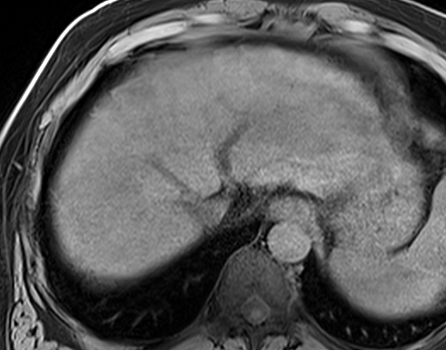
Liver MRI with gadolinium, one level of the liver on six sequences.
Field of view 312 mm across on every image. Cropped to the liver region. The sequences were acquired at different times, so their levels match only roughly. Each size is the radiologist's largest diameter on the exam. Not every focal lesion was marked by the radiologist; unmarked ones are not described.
(1/6) Pre-contrast T1 with fat suppression. An observation of 1.5 cm in segment 8 is slightly brighter than the liver on pre-contrast T1.
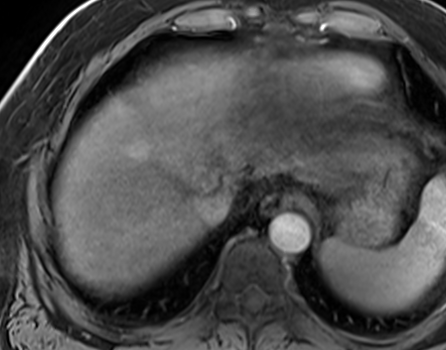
(2/6) Fat-suppressed T1, arterial phase. The observation shows arterial phase hyperenhancement.
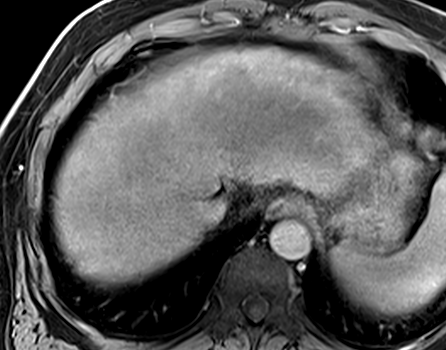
(3/6) Fat-suppressed T1, portal venous phase. The observation is not visible in the portal venous phase.
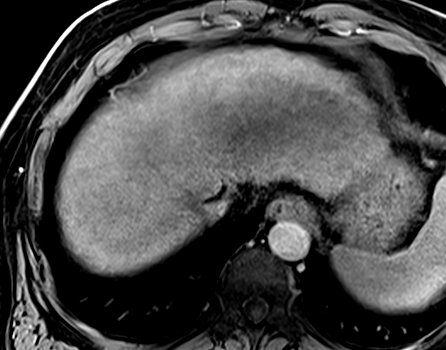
(4/6) T1 fat-sat after contrast, delayed phase. The observation cannot be told from the liver in the delayed phase.
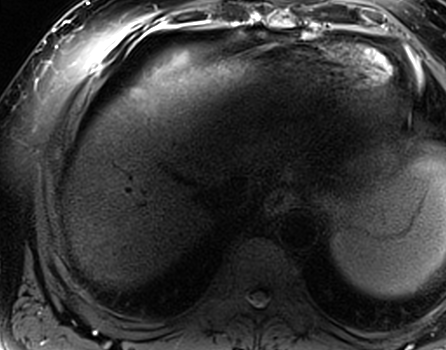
(5/6) Fat-suppressed T2. The observation has no correlate on T2.
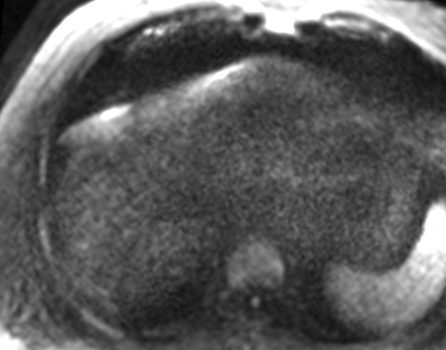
(6/6) DWI at high b-value, b800. The observation cannot be told from the liver on high b-value diffusion.
Summary: 1.5 cm segment 8 observation. LR-3, intermediate probability of malignancy. Recorded as a presumed dysplastic nodule; not diagnosed as HCC.